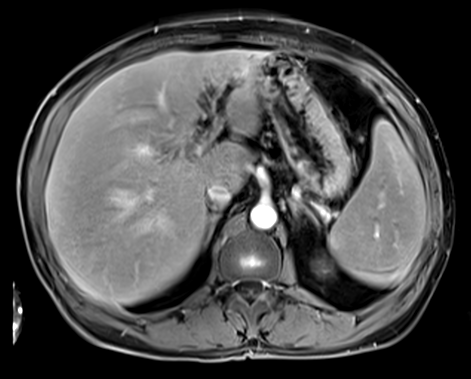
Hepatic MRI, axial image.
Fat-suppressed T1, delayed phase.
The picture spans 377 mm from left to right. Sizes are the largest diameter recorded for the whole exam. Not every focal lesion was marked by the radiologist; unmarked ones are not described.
- Impression: No HCC was found on this exam. No cirrhosis was recorded.